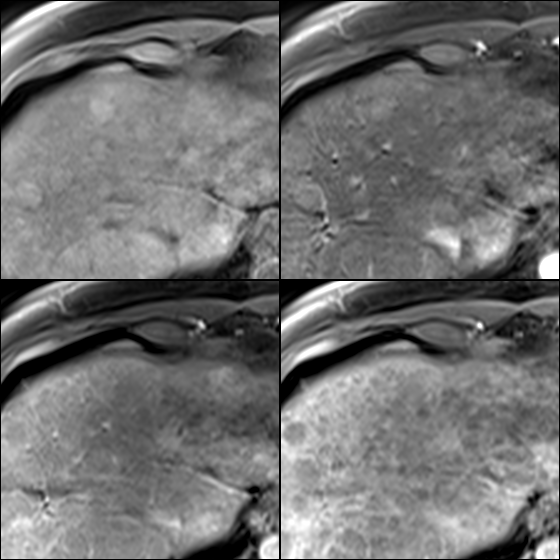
Hepatic MRI with an extracellular gadolinium agent, four enlarged views of one part of the liver in one picture.
Tiles from left to right. Upper row: pre-contrast T1; arterial phase. Lower row: portal venous phase; delayed phase.
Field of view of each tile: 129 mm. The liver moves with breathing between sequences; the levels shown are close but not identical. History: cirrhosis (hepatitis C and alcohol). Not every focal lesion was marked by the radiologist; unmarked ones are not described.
FINDINGS: There is a 12 mm segment 4 lesion. It is brighter than the liver on pre-contrast T1. It is brighter than the liver in the arterial phase. It has no correlate in the portal venous phase or in the delayed phase.
Impression: Lesion of 12 mm in segment 4. Major LI-RADS features recorded: arterial phase hyperenhancement. LR-3, intermediate probability of malignancy. The radiologist's working diagnosis was a dysplastic nodule.